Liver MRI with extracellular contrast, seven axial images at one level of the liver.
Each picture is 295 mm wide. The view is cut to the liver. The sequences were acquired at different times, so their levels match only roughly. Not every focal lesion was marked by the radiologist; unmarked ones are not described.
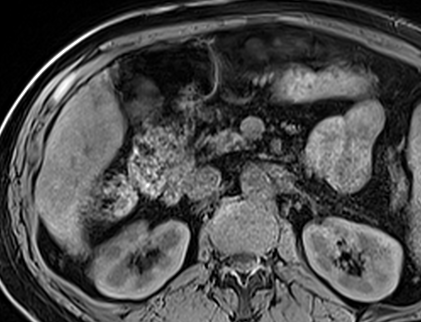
1. Unenhanced T1 fat-sat. The lesion of 12 mm in segment 5 is not visible on pre-contrast T1.
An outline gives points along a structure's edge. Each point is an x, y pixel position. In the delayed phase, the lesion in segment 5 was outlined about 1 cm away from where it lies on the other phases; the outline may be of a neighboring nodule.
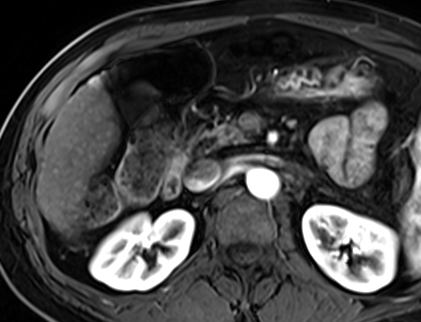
2. T1 fat-sat after contrast, arterial phase. The lesion shows arterial phase hyperenhancement. The outline of the lesion runs through 92,77 98,77 100,84 97,86 91,85 89,80.
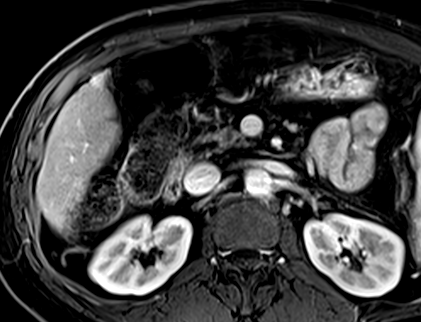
3. T1 fat-sat after contrast, portal venous phase. The lesion is brighter than the liver in the portal venous phase and has no enhancing capsule. Outline of the lesion: 99,74 103,77 103,86 100,89 90,83 92,78.
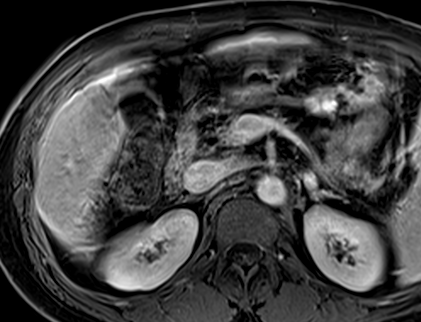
4. Delayed phase T1 with fat suppression. The lesion is brighter than the liver in the delayed phase. Outline of the lesion: 88,86 96,87 94,93 87,92.
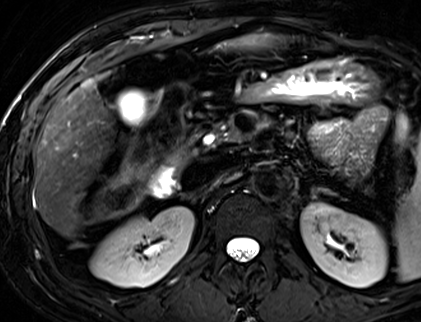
5. T2 fat-sat. The lesion is brighter than the liver on T2. Outline of the lesion: 89,78 94,82 91,91 86,90 81,86 81,84.
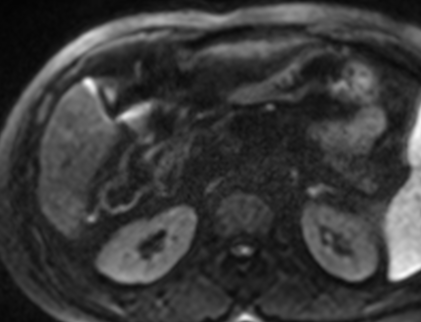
6. Diffusion-weighted, high b-value (b = 800). The lesion is brighter than the liver on high b-value diffusion. Outline of the lesion: 85,77 90,77 95,84 95,92 92,95 85,90 83,85.
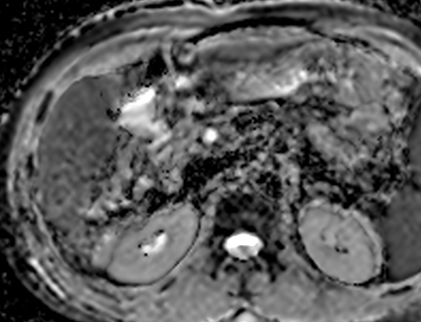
7. ADC map. The lesion is visible on the ADC map. The outline of the lesion runs through 86,79 90,79 93,82 95,90 92,91 85,85.
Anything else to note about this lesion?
The radiologist also recorded washout in the portal venous phase, which is hard to see on these images.
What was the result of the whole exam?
12 mm lesion in segment 5. LR-5 (definitely HCC). Diagnosed as hepatocellular carcinoma on imaging.